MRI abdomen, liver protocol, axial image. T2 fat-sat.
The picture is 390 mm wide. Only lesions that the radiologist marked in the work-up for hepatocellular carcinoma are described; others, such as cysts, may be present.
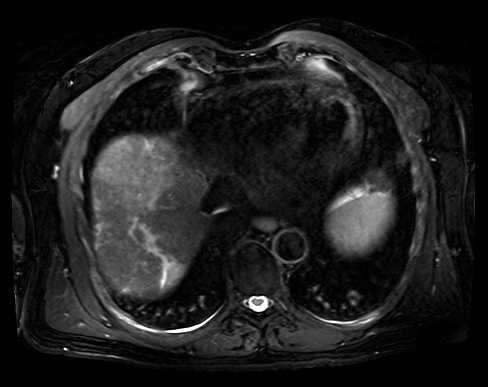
A 70 mm observation in segment VIII is seen. It has high signal on T2.
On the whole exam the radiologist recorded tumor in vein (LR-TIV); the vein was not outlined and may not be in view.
Recorded diagnosis: HCC.